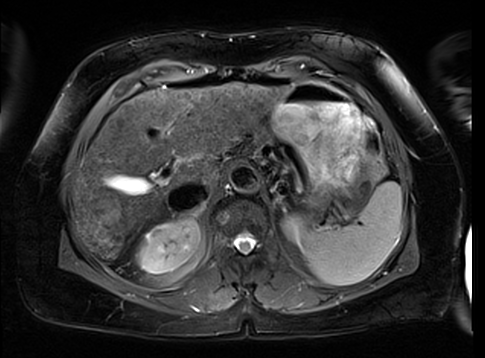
MRI abdomen, liver protocol, axial image.
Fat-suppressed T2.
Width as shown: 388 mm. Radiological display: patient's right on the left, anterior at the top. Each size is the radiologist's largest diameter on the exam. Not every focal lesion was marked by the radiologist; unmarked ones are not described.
Findings: A 30 mm lesion in segment 5 is seen. It is slightly brighter than the liver on T2.
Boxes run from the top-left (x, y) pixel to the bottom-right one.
The lesion lies within (98, 199) to (120, 225).
Conclusion: Reading of the full exam: LI-RADS LR-5. Biopsy showed well differentiated hepatocellular carcinoma.